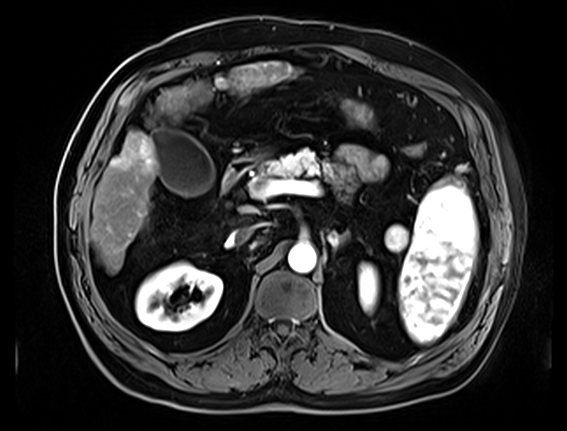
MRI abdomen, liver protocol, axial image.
Fat-suppressed T1, arterial phase.
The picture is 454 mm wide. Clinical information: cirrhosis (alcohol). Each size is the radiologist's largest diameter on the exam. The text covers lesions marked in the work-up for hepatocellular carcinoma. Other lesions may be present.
Reading: There is a 4.8 cm mass in segment V. It enhances more than the liver in the arterial phase.
Conclusion: With all sequences, the radiologist's category is LR-5 (definitely HCC). Tissue diagnosis: well differentiated HCC.